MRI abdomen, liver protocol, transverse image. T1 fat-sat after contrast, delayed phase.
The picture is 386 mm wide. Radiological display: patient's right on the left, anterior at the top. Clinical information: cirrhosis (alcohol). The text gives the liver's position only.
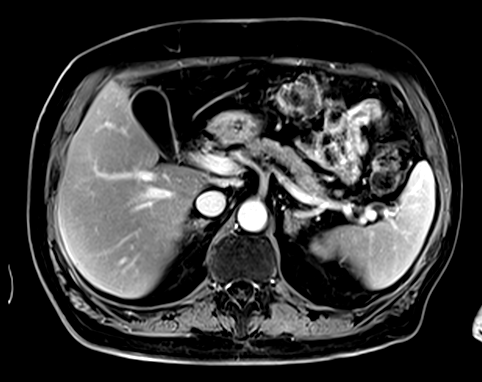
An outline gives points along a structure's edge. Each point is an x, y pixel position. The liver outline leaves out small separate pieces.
The outline of the liver runs through 124,83 126,85 128,109 132,115 132,121 159,157 167,164 176,166 183,172 205,175 216,179 207,187 196,202 195,208 187,222 187,227 174,250 170,261 160,274 149,282 141,295 123,295 121,293 105,290 101,287 91,274 82,267 82,264 66,238 60,220 61,179 66,166 66,158 69,154 74,138 88,115 109,94.